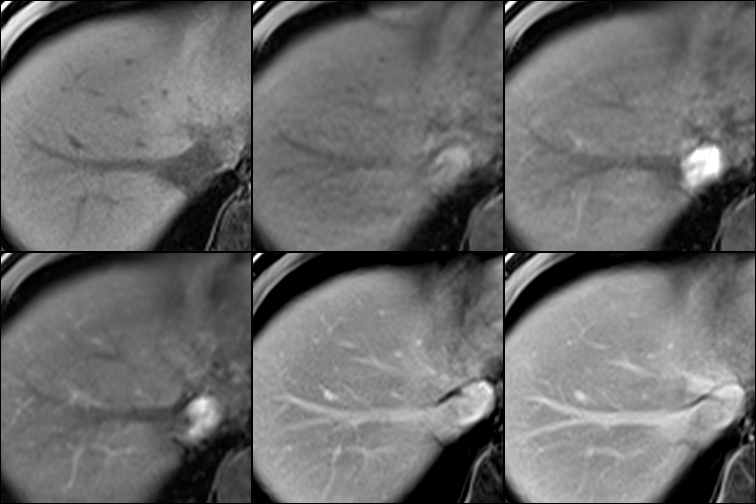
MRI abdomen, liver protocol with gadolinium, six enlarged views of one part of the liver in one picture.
Top row, left to right: pre-contrast T1; first of three arterial acquisitions; second of three arterial acquisitions. Bottom row: arterial phase, third of three in one breath-hold; portal venous phase; delayed phase.
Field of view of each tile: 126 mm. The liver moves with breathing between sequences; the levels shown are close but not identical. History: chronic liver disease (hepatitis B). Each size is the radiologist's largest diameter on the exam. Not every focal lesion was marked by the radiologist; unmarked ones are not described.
No HCC was found on this exam.